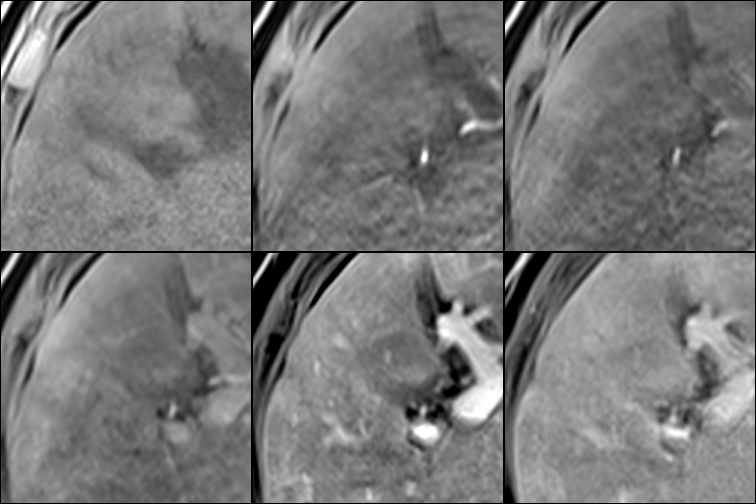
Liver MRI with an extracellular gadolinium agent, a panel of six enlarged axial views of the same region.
Top row, left to right: pre-contrast T1; arterial phase, first of three in one breath-hold; arterial phase, second of three in one breath-hold. Bottom row: third of three arterial acquisitions; portal venous phase; delayed phase.
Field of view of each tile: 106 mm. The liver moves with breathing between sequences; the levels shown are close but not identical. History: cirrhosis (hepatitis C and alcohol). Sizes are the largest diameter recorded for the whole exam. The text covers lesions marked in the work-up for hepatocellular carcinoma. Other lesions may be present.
- Impression: This patient had no HCC.